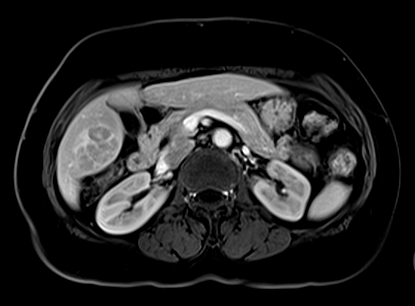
MRI abdomen, liver protocol, axial image.
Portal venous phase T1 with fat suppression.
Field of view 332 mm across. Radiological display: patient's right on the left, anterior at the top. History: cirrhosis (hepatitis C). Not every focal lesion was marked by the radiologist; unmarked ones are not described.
Description: A 47 mm lesion in segment V is seen. It shows washout in the portal venous phase and has an enhancing capsule.
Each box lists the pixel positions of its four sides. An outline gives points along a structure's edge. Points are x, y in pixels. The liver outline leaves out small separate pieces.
Position of the lesion: left=72, top=126, right=117, bottom=173.
Summary: On the whole exam it was read as LR-5 (definitely HCC). Biopsy showed well differentiated hepatocellular carcinoma.
Liver outline: (222, 74) (257, 75) (278, 83) (282, 87) (282, 92) (276, 96) (257, 98) (251, 101) (223, 102) (221, 104) (178, 104) (176, 102) (156, 101) (154, 99) (145, 99) (143, 97) (138, 99) (132, 96) (129, 101) (117, 102) (116, 103) (119, 106) (120, 105) (119, 112) (125, 121) (126, 131) (125, 145) (122, 148) (119, 157) (111, 168) (83, 181) (83, 197) (80, 203) (70, 202) (65, 199) (59, 188) (59, 181) (55, 168) (55, 148) (58, 143) (58, 137) (64, 127) (87, 102) (98, 94) (117, 85) (120, 87) (128, 85) (129, 95) (131, 97) (135, 90) (141, 90) (150, 85).